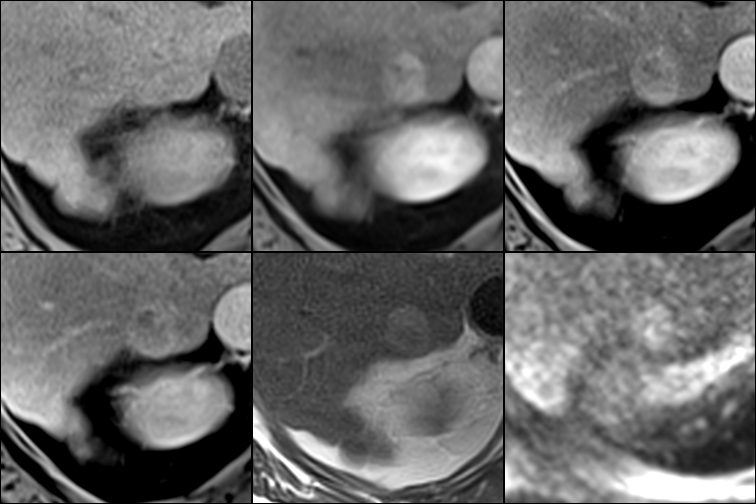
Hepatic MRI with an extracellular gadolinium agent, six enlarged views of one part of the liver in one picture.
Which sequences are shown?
Tiles from left to right. Upper row: pre-contrast T1; arterial phase; portal venous phase. Lower row: delayed phase; T2 with incomplete fat suppression; high-b DWI.
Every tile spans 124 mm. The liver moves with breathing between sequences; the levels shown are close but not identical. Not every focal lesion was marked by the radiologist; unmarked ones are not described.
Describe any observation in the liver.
There is a 3.2 cm observation in segment VI. It is hyperenhancing in the arterial phase. It remains hyperintense to the liver in the portal venous phase without washout and has a non-enhancing capsule. It is about isointense to the liver in the delayed phase and is bordered by an enhancing capsule. It is mildly hyperintense on T2. It is hyperintense on high b-value diffusion. It has no correlate on pre-contrast T1. Washout in the delayed phase was recorded for this lesion and is subtle at most on these views.
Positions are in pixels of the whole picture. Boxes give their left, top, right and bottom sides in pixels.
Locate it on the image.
Position of the observation on the high-b DWI tile: left=638, top=305, right=673, bottom=345. Position of the observation on the delayed phase tile: left=127, top=301, right=175, bottom=357.
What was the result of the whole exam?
Observation of 3.2 cm in segment VI. Major LI-RADS features recorded: arterial phase hyperenhancement, washout and an enhancing capsule. LR-5 (definitely HCC). Diagnosed as hepatocellular carcinoma on imaging.